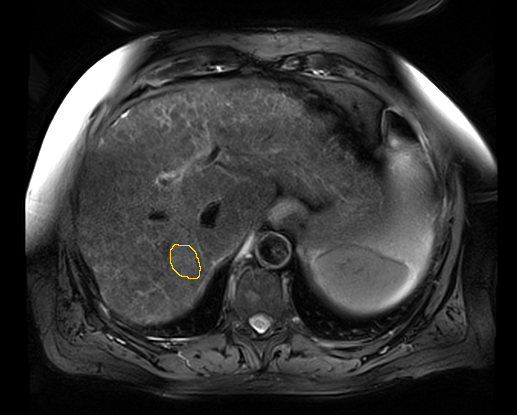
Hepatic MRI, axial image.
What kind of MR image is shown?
T2 fat-sat.
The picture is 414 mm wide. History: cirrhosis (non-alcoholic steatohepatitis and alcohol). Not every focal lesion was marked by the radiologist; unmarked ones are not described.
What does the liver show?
This image shows a 2.8 cm segment VII nodule. It is mildly hyperintense on T2.
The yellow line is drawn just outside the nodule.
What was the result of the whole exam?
With all sequences, the radiologist's category is LR-5 (definitely HCC). Tissue diagnosis: well differentiated HCC.